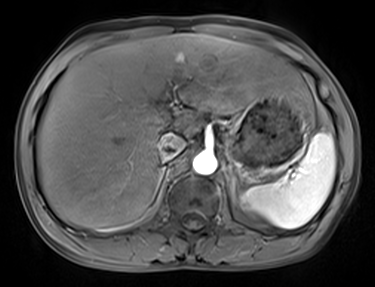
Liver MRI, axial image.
Fat-suppressed T1, arterial phase.
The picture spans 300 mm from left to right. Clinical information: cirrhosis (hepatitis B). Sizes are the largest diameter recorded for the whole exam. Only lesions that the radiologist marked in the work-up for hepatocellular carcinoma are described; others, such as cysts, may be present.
{"findings": "An observation of 12 mm in segment 2 is seen. It shows arterial phase hyperenhancement. 18 mm segment 2 observation. It is darker than the liver in the arterial phase. The radiologist also recorded arterial phase hyperenhancement, which is hard to see on this image.",
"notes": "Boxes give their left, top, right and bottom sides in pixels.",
"position": "The 12 mm observation in segment 2 lies within left=176, top=52, right=184, bottom=62. Position of the 18 mm observation in segment 2: left=200, top=54, right=217, bottom=71."}